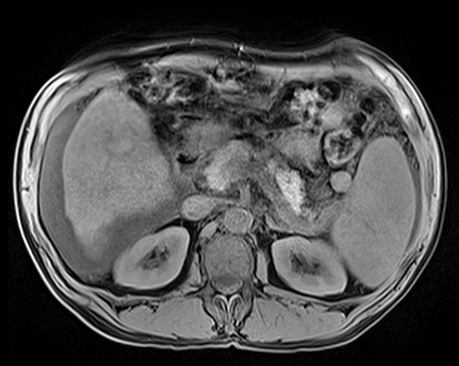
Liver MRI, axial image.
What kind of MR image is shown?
Fat-suppressed T1 before contrast.
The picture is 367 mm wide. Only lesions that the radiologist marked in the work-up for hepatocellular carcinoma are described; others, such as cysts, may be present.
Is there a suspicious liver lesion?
Lesion of 18 mm in segment 5. It is slightly brighter than the liver on pre-contrast T1. It is cut away from its widest part here.
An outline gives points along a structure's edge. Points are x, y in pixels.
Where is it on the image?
Outline of the lesion: (123, 142) (129, 142) (131, 145) (130, 147) (125, 149) (121, 145).